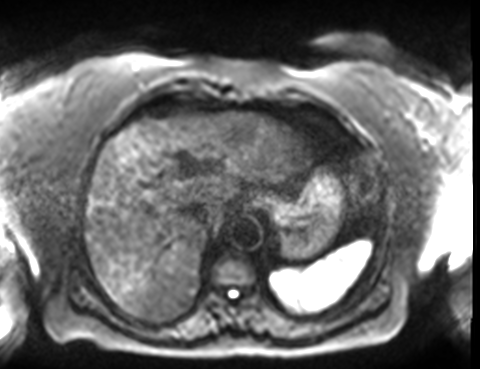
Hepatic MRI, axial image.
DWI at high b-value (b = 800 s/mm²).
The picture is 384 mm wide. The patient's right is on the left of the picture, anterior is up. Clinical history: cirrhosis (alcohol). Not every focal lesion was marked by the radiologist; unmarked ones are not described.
No hepatocellular carcinoma was diagnosed in this patient.